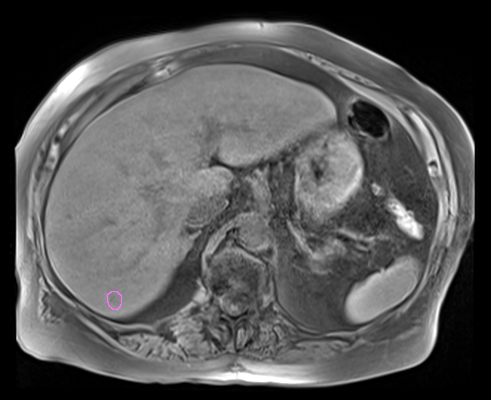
Liver MRI, axial slice.
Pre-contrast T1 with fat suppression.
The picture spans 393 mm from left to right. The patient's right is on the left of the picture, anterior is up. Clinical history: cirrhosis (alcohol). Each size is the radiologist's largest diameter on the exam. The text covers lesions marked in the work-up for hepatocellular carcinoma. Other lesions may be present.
A 1.6 cm segment 7 lesion is seen. It has nearly the same signal as the liver on pre-contrast T1. It is cut away from its widest part here.
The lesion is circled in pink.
On the whole exam it was read as LR-5, definitely HCC. HCC by imaging criteria.